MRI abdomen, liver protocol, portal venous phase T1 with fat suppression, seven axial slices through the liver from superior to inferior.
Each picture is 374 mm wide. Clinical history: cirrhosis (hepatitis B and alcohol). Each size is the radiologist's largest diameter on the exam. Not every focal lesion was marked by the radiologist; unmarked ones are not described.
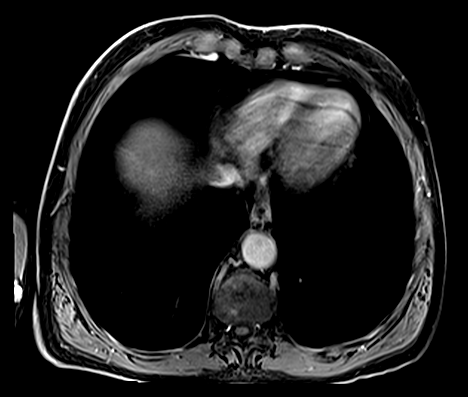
(1/7)
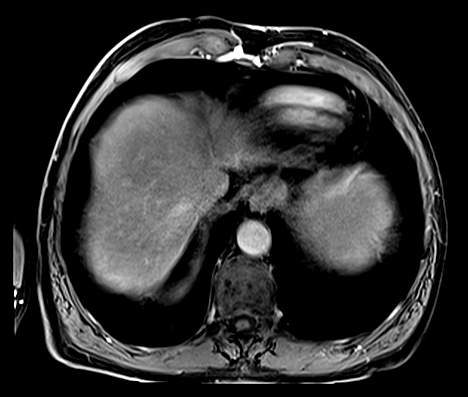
(2/7)
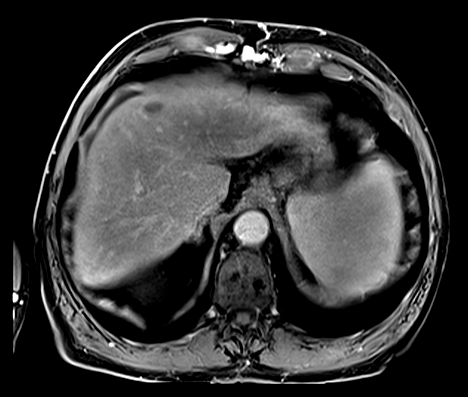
(3/7)
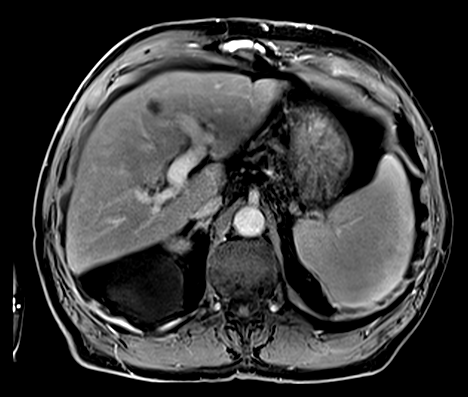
(4/7)
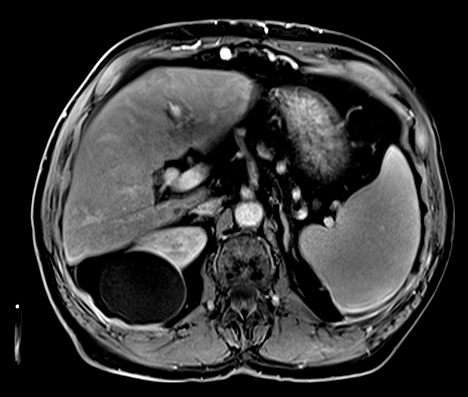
(5/7)
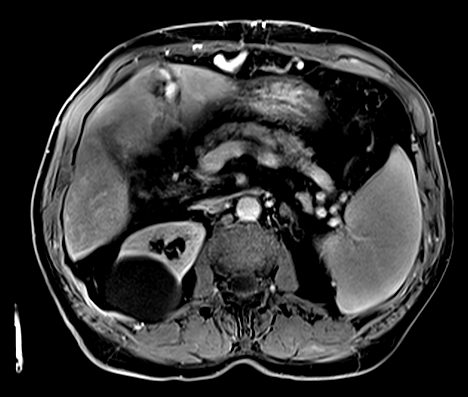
(6/7)
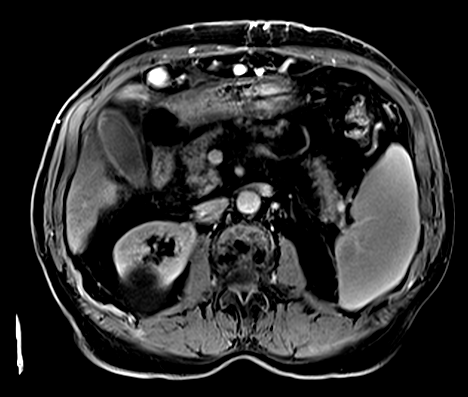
(7/7)
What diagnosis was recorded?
No HCC was found on this exam.